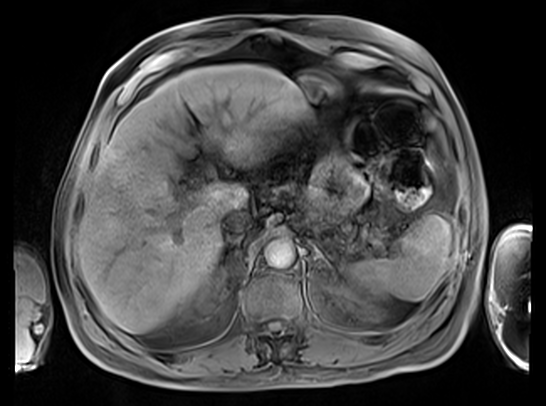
Hepatic MRI, axial slice.
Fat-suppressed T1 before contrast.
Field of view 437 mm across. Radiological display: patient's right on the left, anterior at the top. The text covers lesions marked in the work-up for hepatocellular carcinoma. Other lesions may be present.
- Impression: No hepatocellular carcinoma was diagnosed in this patient. Known cirrhosis.